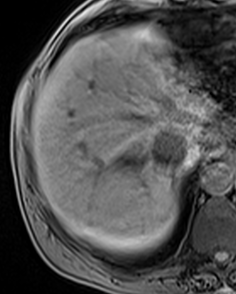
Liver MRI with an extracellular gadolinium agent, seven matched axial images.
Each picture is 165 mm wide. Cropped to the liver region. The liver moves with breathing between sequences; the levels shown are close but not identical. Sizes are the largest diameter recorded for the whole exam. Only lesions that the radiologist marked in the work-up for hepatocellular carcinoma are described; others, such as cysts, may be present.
1. Fat-suppressed T1 before contrast.
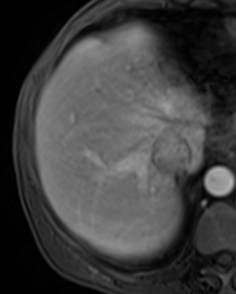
2. T1 fat-sat, early after contrast.
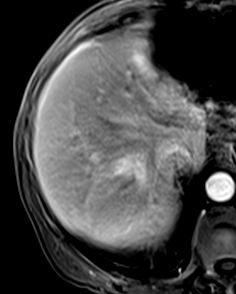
3. T1 fat-sat after contrast, portal venous phase.
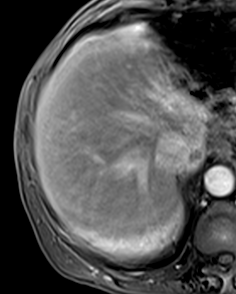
4. T1 fat-sat after contrast, delayed phase.
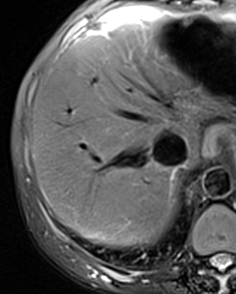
5. T2 with fat suppression.
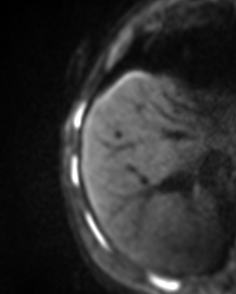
6. DWI at high b-value, b800.
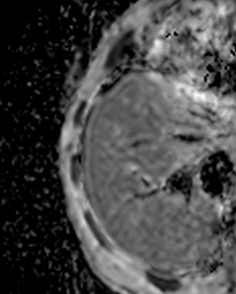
7. ADC map.
{"impression": "No HCC was found on this exam. No cirrhosis was recorded."}